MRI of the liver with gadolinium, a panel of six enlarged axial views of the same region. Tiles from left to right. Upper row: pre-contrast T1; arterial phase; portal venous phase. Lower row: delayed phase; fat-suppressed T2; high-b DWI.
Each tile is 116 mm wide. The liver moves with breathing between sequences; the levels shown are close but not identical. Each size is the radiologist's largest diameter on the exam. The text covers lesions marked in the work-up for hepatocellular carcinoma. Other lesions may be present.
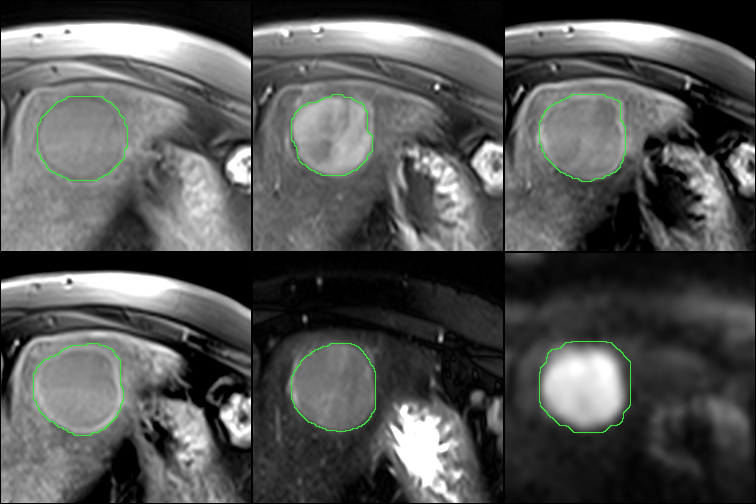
An observation of 42 mm in segment 3 is seen. It has nearly the same signal as the liver on pre-contrast T1. It is hyperenhancing in the arterial phase. It is brighter than the liver in the portal venous phase. It has nearly the same signal as the liver in the delayed phase and has an enhancing capsule. It has high signal on T2. It is much brighter than the liver on high b-value diffusion. Washout was recorded for this lesion and is subtle at most on these views.
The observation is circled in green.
Major LI-RADS features recorded: arterial phase hyperenhancement, washout and an enhancing capsule. LR-5 (definitely HCC). Diagnosed as hepatocellular carcinoma on imaging.